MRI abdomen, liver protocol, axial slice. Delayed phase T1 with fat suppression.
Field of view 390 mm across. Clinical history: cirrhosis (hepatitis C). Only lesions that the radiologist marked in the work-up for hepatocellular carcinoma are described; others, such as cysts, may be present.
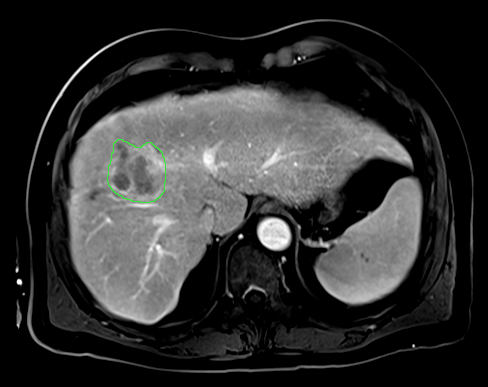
- Findings: This image shows a 7.0 cm lesion in segment 8. It shows washout in the delayed phase and has an enhancing capsule.
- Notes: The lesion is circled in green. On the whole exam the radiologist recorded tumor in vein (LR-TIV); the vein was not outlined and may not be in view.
- Impression: Recorded as hepatocellular carcinoma.